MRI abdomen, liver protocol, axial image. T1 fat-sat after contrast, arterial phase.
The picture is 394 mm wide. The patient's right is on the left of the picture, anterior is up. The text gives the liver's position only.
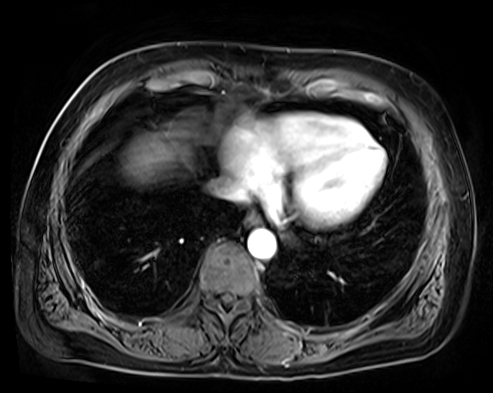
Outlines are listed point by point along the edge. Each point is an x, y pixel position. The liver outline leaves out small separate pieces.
The liver's border passes through 224,109 228,109 228,116 216,129 211,138 204,140 197,146 192,164 188,170 150,181 133,180 126,177 122,172 122,166 127,154 142,141 155,134 168,132 180,120 189,117 203,117.